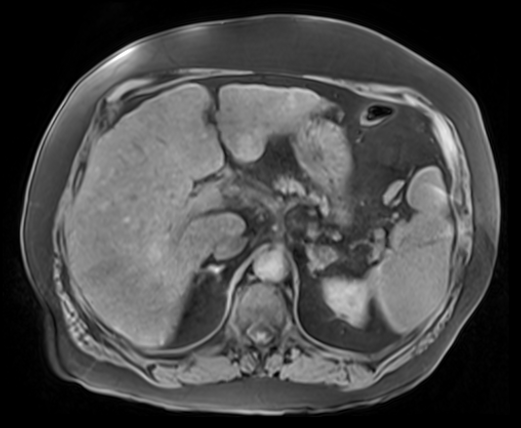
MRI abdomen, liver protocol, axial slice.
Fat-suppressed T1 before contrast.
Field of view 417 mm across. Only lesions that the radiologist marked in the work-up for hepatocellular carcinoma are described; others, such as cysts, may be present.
FINDINGS: A nodule in segment VI is seen. It is brighter than the liver on pre-contrast T1. There is a 2.5 cm nodule in segment III. It is hyperintense on pre-contrast T1.
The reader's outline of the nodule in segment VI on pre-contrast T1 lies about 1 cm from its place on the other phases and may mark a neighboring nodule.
Conclusion: Whole exam. The nodule in segment III: LR-5, HCC by imaging.